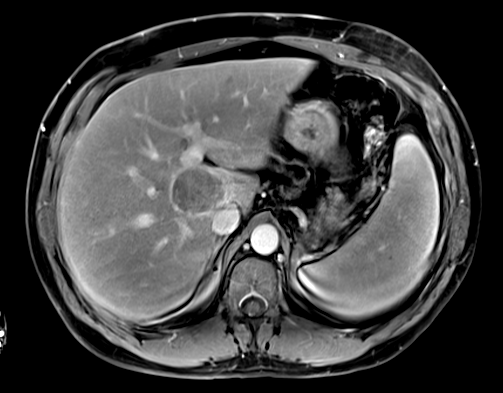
Liver MRI, axial slice.
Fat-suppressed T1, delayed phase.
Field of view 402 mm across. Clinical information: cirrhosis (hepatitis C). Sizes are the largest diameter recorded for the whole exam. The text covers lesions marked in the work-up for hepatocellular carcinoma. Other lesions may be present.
Description: This image shows an observation in segment VII. It is about isointense to the liver in the delayed phase. This image shows an observation of 70 mm in segment I. It washes out in the delayed phase and is bordered by an enhancing capsule. This slice passes off its center.
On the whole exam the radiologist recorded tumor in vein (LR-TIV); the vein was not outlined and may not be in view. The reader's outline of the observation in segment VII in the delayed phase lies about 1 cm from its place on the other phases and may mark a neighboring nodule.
Conclusion: Whole exam. The observation in segment I: recorded as HCC.